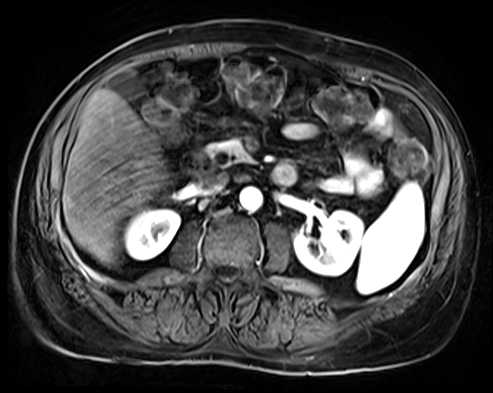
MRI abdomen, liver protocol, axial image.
Fat-suppressed T1, arterial phase.
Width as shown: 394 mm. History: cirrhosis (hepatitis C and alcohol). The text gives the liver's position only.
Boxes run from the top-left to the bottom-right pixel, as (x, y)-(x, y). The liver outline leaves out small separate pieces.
Bounding box of the liver: (67, 93)-(161, 260).